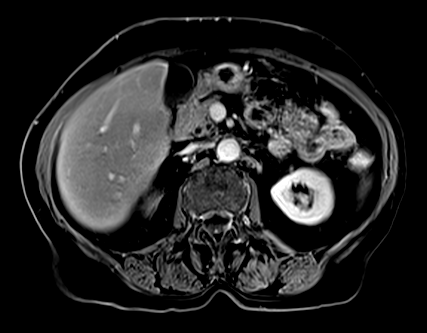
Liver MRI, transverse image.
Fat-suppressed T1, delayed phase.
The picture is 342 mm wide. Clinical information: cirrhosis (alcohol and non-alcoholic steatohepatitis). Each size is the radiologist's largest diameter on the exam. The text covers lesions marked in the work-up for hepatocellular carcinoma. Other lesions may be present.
This patient had no HCC.